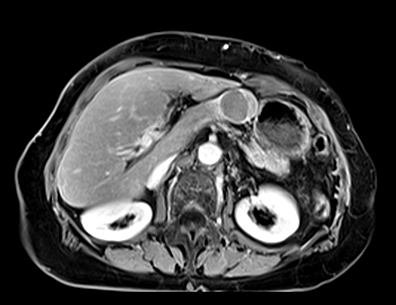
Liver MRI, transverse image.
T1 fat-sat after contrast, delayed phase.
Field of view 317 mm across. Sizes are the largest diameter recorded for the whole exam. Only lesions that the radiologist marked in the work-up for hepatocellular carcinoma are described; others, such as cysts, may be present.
Description: Lesion of 32 mm in the liver. It is darker than the liver in the delayed phase (washout) and has an enhancing capsule.
Impression: With all sequences, the radiologist's category is LR-5, definitely HCC. Biopsy showed moderately differentiated hepatocellular carcinoma.